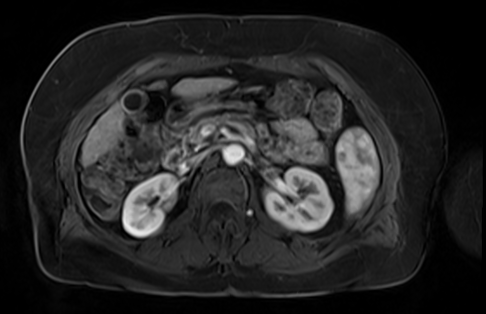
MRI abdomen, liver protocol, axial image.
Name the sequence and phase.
T1 fat-sat after contrast, arterial phase.
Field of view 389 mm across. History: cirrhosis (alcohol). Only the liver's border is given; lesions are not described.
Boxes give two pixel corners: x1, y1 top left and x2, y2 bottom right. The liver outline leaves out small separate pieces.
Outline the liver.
The liver lies within x1=83 y1=102 x2=122 y2=164. A separate part of the liver in this plane: x1=173 y1=79 x2=231 y2=93. Another part of it: x1=146 y1=83 x2=166 y2=89.